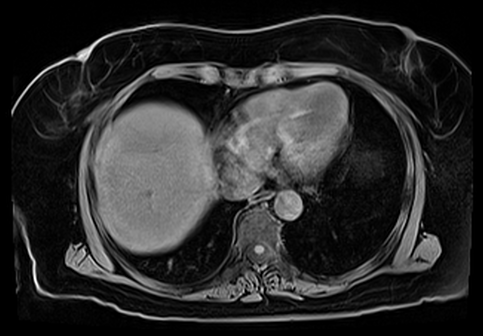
MRI abdomen, liver protocol, axial slice.
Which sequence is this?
Fat-suppressed T1 before contrast.
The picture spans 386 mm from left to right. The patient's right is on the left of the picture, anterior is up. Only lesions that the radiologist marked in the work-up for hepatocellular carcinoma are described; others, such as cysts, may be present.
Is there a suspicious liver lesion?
No hepatocellular carcinoma was diagnosed in this patient. No cirrhosis was recorded.